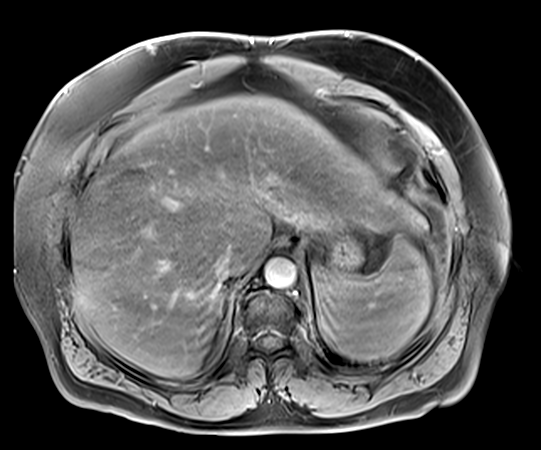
MRI abdomen, liver protocol, axial image.
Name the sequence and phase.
Delayed phase T1 with fat suppression.
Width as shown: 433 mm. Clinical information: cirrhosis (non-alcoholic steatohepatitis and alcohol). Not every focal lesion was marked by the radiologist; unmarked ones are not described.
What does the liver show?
No HCC was found on this exam.